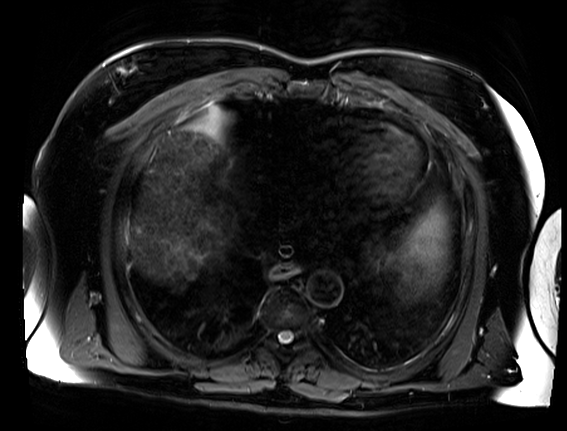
Liver MRI, fat-suppressed T2, series of seven axial images through the liver, cranial to caudal.
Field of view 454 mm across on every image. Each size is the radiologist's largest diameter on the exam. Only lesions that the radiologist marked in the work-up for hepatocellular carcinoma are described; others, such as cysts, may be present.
Image 1 of 7
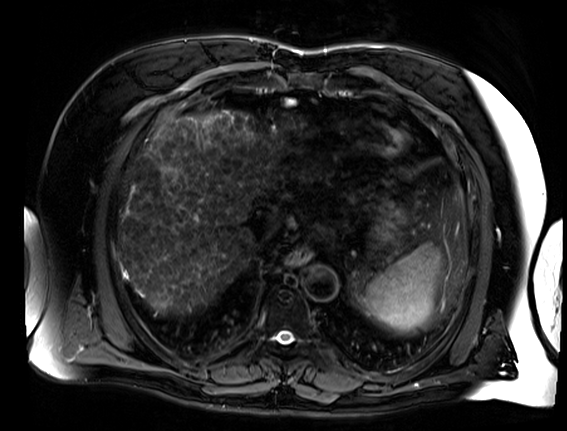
Image 2 of 7
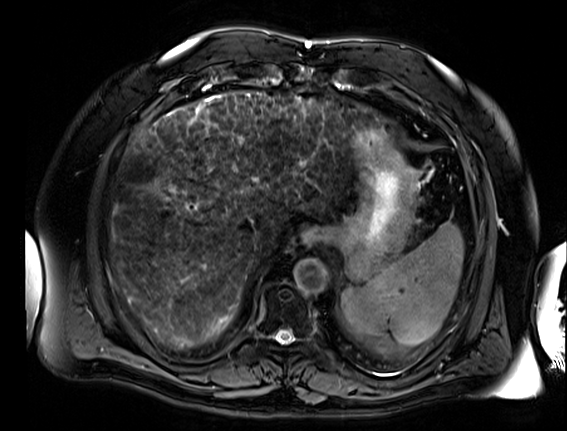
Image 3 of 7
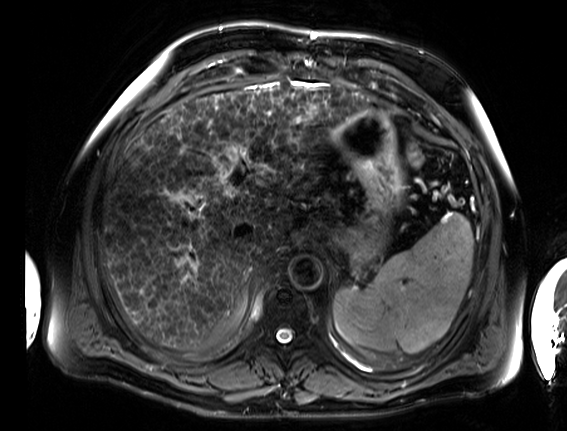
Image 4 of 7
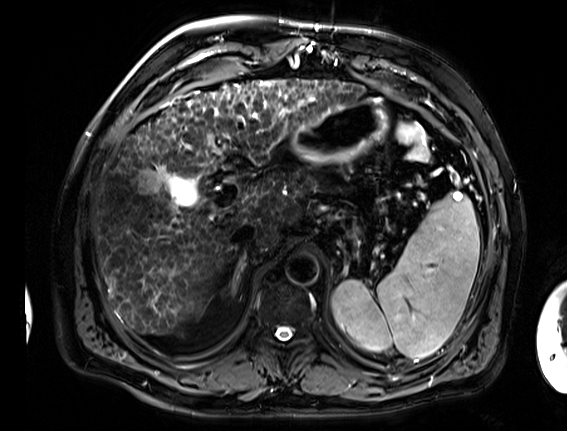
Image 5 of 7: An observation of 48 mm in segment V is slightly brighter than the liver on T2.
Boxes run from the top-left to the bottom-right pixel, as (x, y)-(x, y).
The observation lies within (138, 170)-(161, 194).
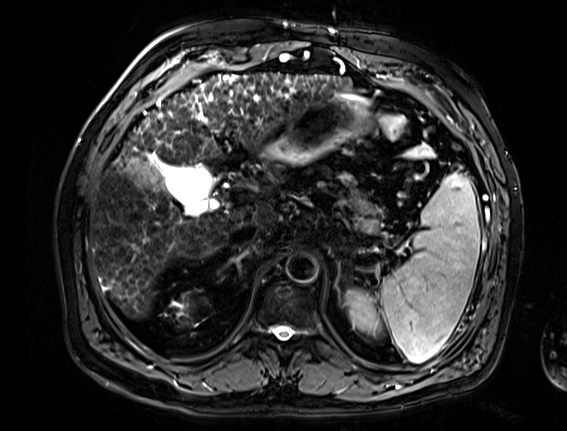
Image 6 of 7: The observation is seen again. Bounding box of the observation: (124, 158)-(165, 193).
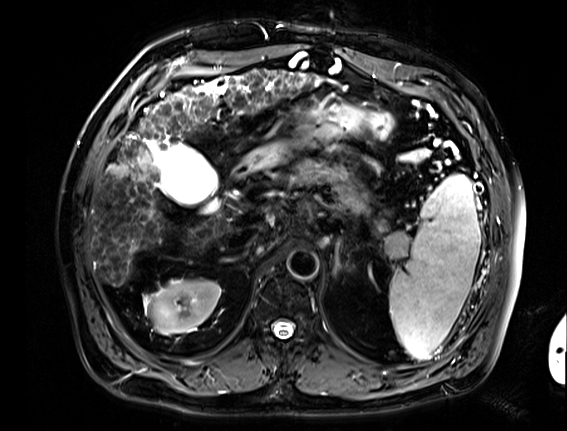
Image 7 of 7: The observation is seen again. Bounding box of the observation: (107, 147)-(157, 181).
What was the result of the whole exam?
Marked on the whole exam (one): observation of 48 mm in segment V, LR-5, biopsy-proven HCC. Recorded pattern: single tumor; Barcelona criteria: early stage. Known cirrhosis. The radiologist recorded extensive cirrhotic distortion, a nodular contour and varices as a sign of portal hypertension.